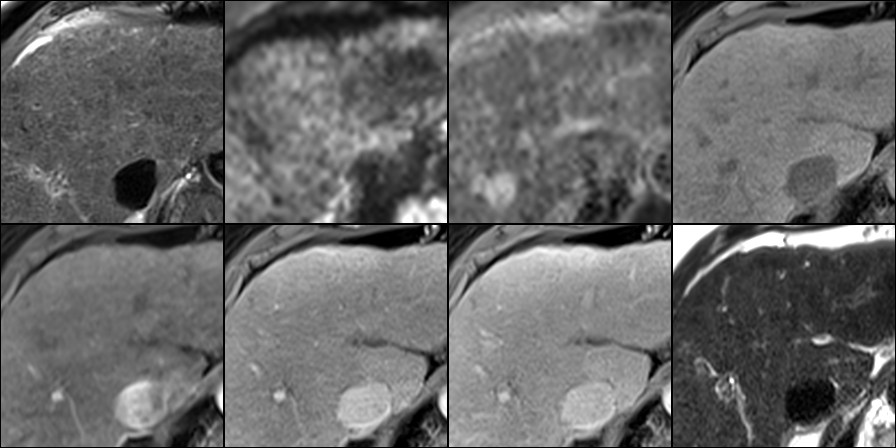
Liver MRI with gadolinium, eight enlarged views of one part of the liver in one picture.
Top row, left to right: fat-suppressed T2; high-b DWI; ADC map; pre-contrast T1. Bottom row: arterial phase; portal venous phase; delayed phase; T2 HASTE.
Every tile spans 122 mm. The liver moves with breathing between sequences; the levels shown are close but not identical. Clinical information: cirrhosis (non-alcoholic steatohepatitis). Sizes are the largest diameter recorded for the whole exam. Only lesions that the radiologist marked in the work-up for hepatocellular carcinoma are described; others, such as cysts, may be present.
Reading: A 16 mm lesion in segment 4 is seen. It is mildly hyperintense on pre-contrast T1. It is hyperintense in the arterial phase. It has no correlate on T2, on high b-value diffusion, on the ADC map, in the portal venous phase or in the delayed phase. No restricted diffusion is seen.
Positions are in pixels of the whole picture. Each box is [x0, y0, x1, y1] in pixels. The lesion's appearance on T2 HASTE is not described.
Position of the lesion on the arterial phase tile: [139, 309, 158, 333].
Summary: 16 mm segment 4 lesion. LI-RADS LR-3. The radiologist's working diagnosis was a dysplastic nodule.